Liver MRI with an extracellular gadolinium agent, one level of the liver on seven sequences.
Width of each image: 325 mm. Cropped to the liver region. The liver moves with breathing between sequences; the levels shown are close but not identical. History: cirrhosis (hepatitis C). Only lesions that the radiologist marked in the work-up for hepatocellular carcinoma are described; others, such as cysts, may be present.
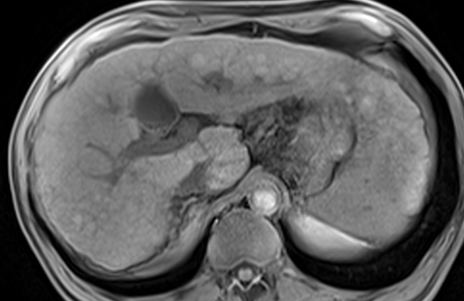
1. Pre-contrast T1 with fat suppression. The 15 mm segment 7 observation cannot be told from the liver on pre-contrast T1.
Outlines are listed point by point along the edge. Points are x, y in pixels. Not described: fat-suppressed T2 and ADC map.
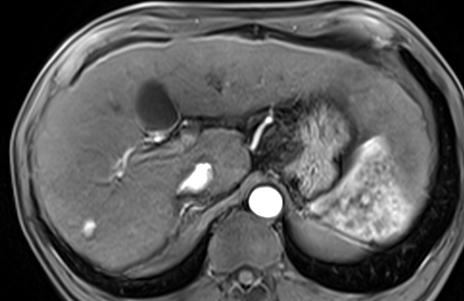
2. Fat-suppressed T1, arterial phase. The observation in segment 7 enhances more than the liver in the arterial phase. Outline of the observation in segment 7: 87,219 95,221 95,227 91,237 85,237 81,231 83,223.
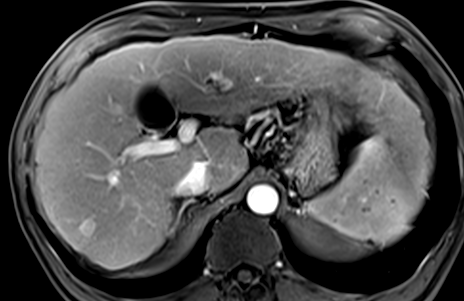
3. Portal venous phase T1 with fat suppression. The observation in segment 7 stays brighter than the liver in the portal venous phase (no washout). Outline of the observation in segment 7: 86,219 91,219 94,222 94,231 90,235 81,235 79,226.
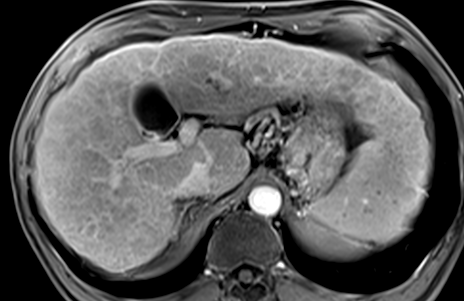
4. Fat-suppressed T1, delayed phase. The observation in segment 7 washes out in the delayed phase and is bordered by an enhancing capsule. The outline of the observation in segment 7 runs through 91,221 97,223 97,231 91,237 87,237 83,231 87,223.
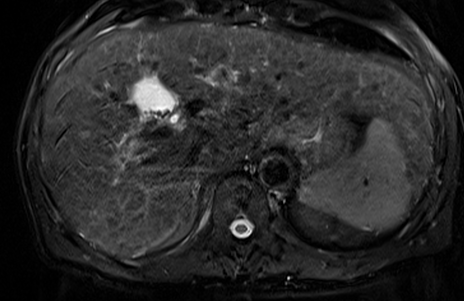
5. T2 fat-sat.
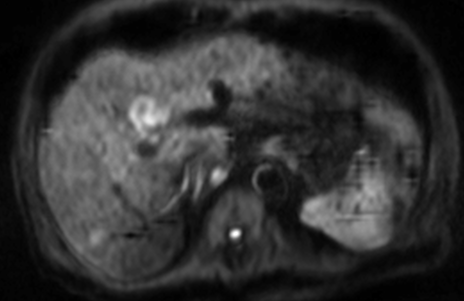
6. DWI at high b-value (b = 600 s/mm²). The observation in segment 7 is brighter than the liver on high b-value diffusion. The outline of the observation in segment 7 runs through 94,230 103,231 103,234 96,245 92,245 90,242.
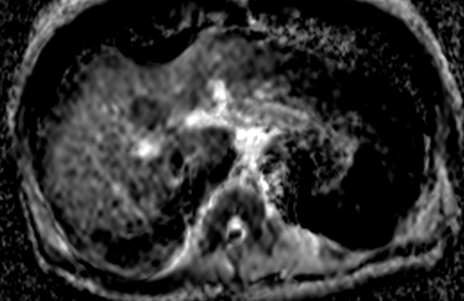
7. ADC map.
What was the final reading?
Observation of 15 mm in segment 7. LR-5, definitely HCC. HCC by imaging criteria. Another marked finding is an observation of 17 mm in segment 1 (LR-5, HCC by imaging).